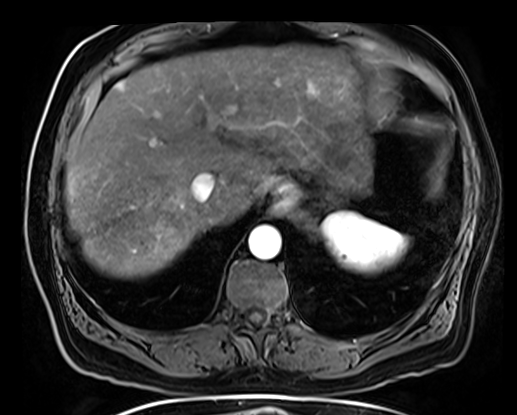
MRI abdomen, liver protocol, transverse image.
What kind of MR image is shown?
Fat-suppressed T1, arterial phase.
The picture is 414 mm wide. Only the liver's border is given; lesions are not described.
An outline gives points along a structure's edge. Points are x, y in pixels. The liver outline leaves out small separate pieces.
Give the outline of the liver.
Liver outline: 242,48 324,50 331,51 348,58 364,73 371,89 374,109 365,130 355,144 342,145 336,148 312,173 296,170 284,160 267,170 253,186 245,206 239,213 224,223 204,226 193,230 172,257 155,271 147,275 123,275 106,269 86,252 85,238 74,228 70,213 71,175 86,133 102,103 106,97 124,81 133,77 137,73 160,63 191,54 209,52 217,53 229,49.